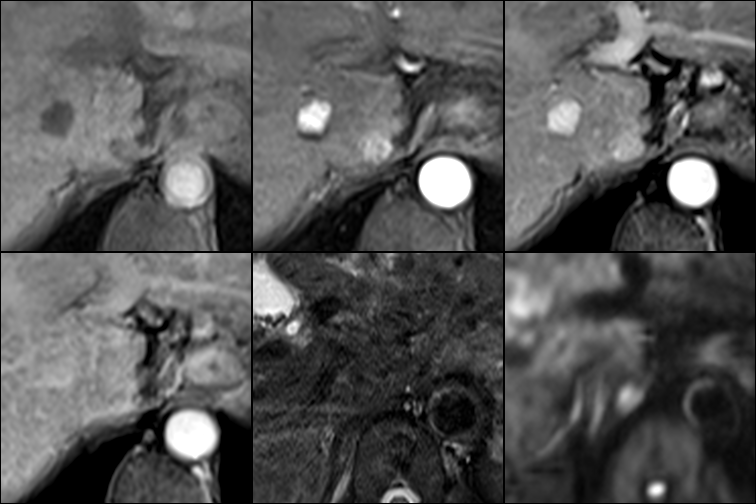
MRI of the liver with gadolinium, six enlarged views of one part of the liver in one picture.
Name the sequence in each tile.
Top row, left to right: pre-contrast T1; arterial phase; portal venous phase. Bottom row: delayed phase; fat-suppressed T2; high-b DWI.
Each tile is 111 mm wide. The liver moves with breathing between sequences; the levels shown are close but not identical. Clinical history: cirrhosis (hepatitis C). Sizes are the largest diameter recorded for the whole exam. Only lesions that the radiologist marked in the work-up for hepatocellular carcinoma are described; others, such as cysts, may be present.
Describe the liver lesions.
This image shows a 17 mm lesion in segment 1. It is visible on pre-contrast T1. It shows arterial phase hyperenhancement. It stays brighter than the liver in the portal venous phase (no washout). It is about isointense to the liver in the delayed phase. It is brighter than the liver on high b-value diffusion. The radiologist also recorded an enhancing capsule in the delayed phase. Washout in the delayed phase was recorded for this lesion and is subtle at most on these views.
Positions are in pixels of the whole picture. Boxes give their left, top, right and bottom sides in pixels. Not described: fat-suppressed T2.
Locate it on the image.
Position of the lesion on the high-b DWI tile: left=615, top=382, right=645, bottom=417.
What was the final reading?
17 mm lesion in segment 1. LR-5, definitely HCC. Diagnosed as hepatocellular carcinoma on imaging.